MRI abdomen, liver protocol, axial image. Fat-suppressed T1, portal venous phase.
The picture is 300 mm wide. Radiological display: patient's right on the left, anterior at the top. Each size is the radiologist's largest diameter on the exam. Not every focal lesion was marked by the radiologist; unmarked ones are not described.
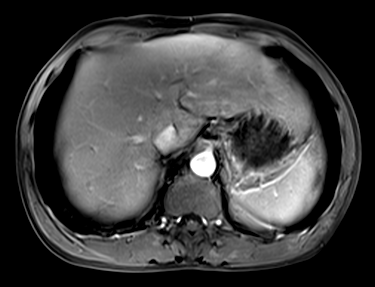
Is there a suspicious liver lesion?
There is an observation of 10 mm in segment 7. It is about isointense to the liver in the portal venous phase and shows no capsule. Washout in the portal venous phase was recorded for this lesion and is subtle at most on this image.
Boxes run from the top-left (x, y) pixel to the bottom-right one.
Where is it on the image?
Bounding box of the observation: (87, 182) to (94, 190).